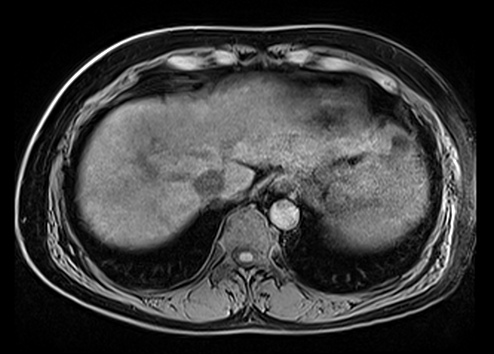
Hepatic MRI, axial slice.
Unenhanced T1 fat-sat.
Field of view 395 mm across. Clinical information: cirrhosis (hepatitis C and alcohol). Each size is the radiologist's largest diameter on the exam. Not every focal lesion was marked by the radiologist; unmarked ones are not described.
- Findings: There is a 3.7 cm lesion in segment 2. It has nearly the same signal as the liver on pre-contrast T1.
- Impression: With all sequences, the radiologist's category is LI-RADS LR-5. Diagnosed as hepatocellular carcinoma on imaging.